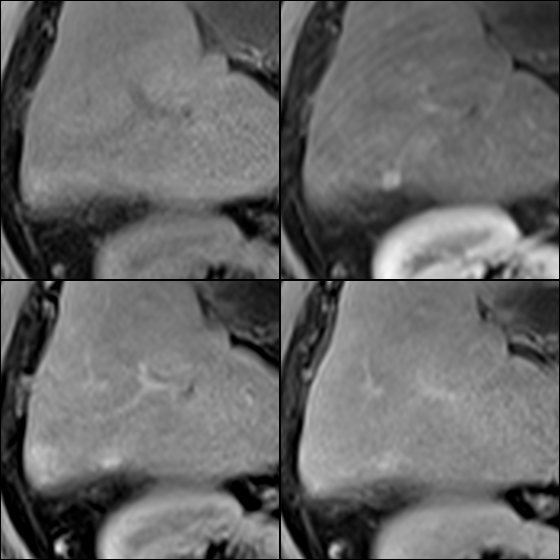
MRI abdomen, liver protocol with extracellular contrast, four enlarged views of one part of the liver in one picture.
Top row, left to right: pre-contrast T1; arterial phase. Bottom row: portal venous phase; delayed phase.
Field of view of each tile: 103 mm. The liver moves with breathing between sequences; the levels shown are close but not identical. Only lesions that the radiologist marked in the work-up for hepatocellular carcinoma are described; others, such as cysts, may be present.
Findings: There is a 1.0 cm observation in segment VI. It is brighter than the liver in the arterial phase. It remains hyperintense to the liver in the portal venous phase without washout and shows no capsule. It stays brighter than the liver in the delayed phase (no washout). It has no correlate on pre-contrast T1.
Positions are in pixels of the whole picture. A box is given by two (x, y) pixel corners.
On the delayed phase tile, the observation lies within (380, 454)-(401, 469).
Conclusion: 1.0 cm segment VI observation. LR-2 (probably benign). Recorded as a hemangioma.